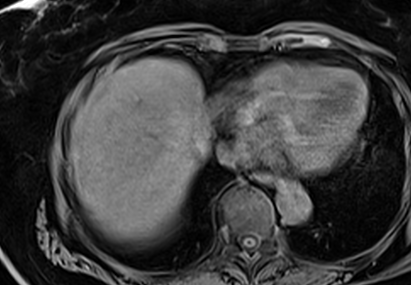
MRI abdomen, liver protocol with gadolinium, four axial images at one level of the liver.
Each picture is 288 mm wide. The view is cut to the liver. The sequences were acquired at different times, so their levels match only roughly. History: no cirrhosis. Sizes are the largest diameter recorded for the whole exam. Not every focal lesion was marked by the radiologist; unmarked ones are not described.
1. Unenhanced T1 fat-sat.
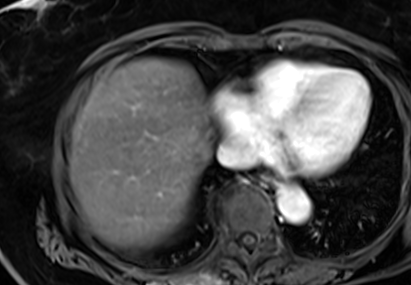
2. Fat-suppressed T1, arterial phase.
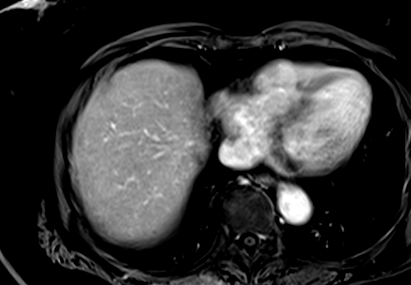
3. Fat-suppressed T1, portal venous phase.
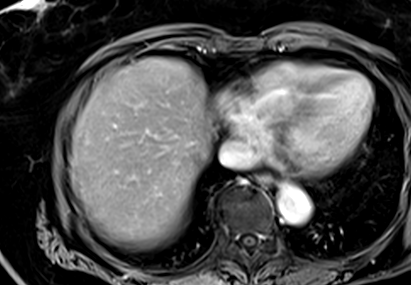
4. Fat-suppressed T1, delayed phase.
This patient had no HCC.